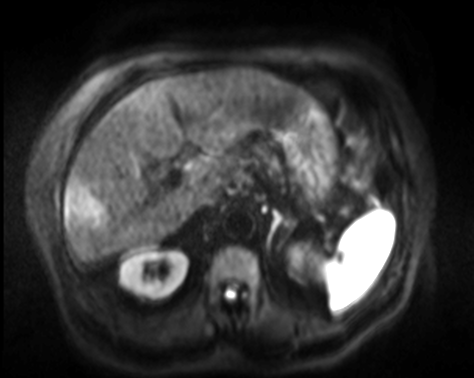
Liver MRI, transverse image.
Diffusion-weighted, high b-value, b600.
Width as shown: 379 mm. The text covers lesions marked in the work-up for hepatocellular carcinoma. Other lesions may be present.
{"findings": "There is a lesion of 63 mm in segments 5, 6, 7 and 8. It is brighter than the liver on high b-value diffusion. This slice passes off its center.",
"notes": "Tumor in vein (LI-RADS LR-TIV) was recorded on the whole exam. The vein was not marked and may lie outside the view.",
"impression": "Tissue diagnosis: HCC."}